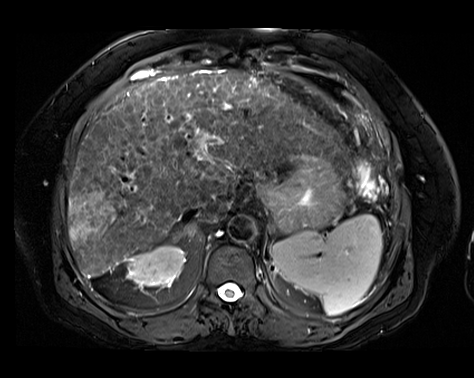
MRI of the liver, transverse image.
Fat-suppressed T2.
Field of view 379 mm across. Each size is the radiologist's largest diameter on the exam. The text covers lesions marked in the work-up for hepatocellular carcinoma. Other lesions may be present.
63 mm lesion in segments V, VI, VII and VIII. It has high signal on T2.
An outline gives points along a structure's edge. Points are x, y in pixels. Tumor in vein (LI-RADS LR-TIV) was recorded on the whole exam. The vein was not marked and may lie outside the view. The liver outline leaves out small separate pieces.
Biopsy showed hepatocellular carcinoma.
The liver's border passes through 224,76 244,76 253,78 259,83 285,96 322,121 342,144 328,149 288,149 285,152 282,162 268,164 253,172 240,173 237,176 225,207 219,214 206,216 204,214 206,208 204,206 192,206 186,204 177,209 171,215 166,228 149,245 122,255 111,264 96,271 91,273 88,272 81,263 74,247 67,208 82,151 102,117 126,98 147,88 166,82 176,82 184,79 204,79.